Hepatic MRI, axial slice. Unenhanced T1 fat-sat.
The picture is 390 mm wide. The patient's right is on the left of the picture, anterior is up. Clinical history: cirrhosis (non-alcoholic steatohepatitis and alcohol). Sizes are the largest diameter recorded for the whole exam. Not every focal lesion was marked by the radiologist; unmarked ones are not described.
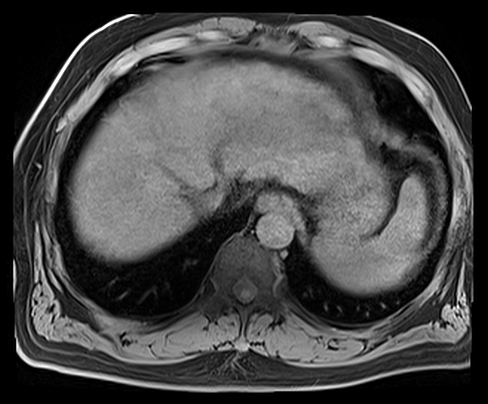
Description: This image shows a 15 mm segment 8 lesion. It is mildly hyperintense on pre-contrast T1.